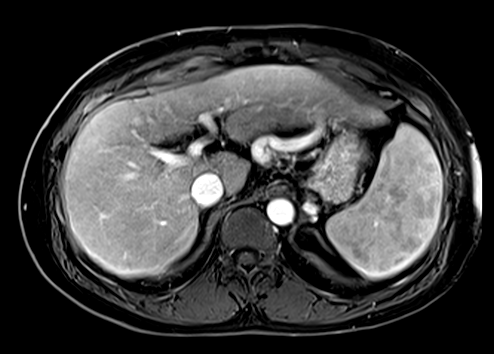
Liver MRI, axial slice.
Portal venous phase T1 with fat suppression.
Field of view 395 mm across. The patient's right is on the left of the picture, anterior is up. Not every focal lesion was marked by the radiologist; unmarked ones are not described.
Findings: 9 mm segment 8 lesion. It remains hyperintense to the liver in the portal venous phase without washout and shows no capsule.
Summary: Reading of the full exam: LI-RADS LR-4. The radiologist's working diagnosis was a dysplastic nodule.